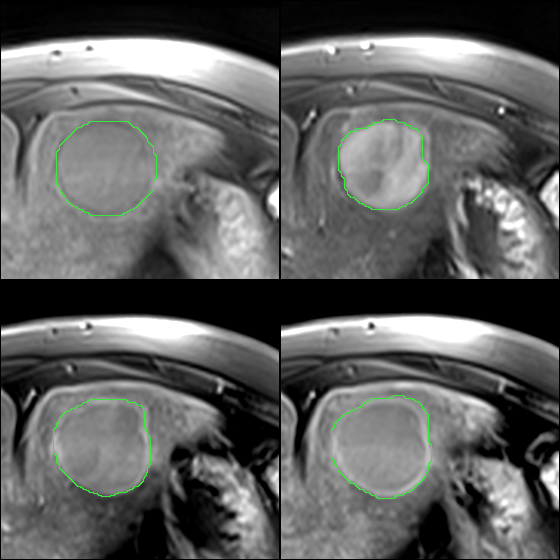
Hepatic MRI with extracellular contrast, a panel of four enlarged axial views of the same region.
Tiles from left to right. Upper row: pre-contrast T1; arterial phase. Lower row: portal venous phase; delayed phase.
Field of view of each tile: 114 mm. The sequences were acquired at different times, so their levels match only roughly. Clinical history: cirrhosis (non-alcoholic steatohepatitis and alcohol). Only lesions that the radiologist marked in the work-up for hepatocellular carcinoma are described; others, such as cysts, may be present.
There is a lesion of 4.2 cm in segment 3. It has nearly the same signal as the liver on pre-contrast T1. It shows arterial phase hyperenhancement. It is brighter than the liver in the portal venous phase. It is about isointense to the liver in the delayed phase and is bordered by an enhancing capsule. Washout was recorded for this lesion and is subtle at most on these views.
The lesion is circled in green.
Major LI-RADS features recorded: arterial phase hyperenhancement, washout and an enhancing capsule. LR-5, definitely HCC. HCC by imaging criteria.